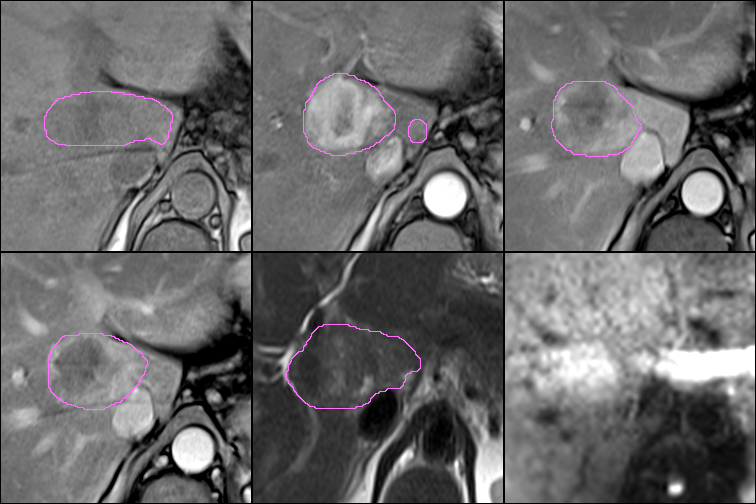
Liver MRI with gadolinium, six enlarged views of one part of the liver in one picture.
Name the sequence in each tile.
Tiles from left to right. Upper row: pre-contrast T1; arterial phase; portal venous phase. Lower row: delayed phase; fat-suppressed T2; high-b DWI.
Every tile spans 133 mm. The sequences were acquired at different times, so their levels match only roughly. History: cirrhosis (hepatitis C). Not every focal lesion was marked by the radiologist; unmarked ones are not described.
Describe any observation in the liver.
There is a 70 mm segment I lesion. It is darker than the liver on pre-contrast T1. It is hyperenhancing in the arterial phase. It is darker than the liver in the portal venous phase (washout) and has an enhancing capsule. It washes out in the delayed phase. It is slightly brighter than the liver on T2.
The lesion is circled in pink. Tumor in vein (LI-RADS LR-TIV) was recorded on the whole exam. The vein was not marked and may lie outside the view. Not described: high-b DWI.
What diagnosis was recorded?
Lesion of 70 mm in segment I. Also recorded: mosaic architecture. Recorded diagnosis: HCC.